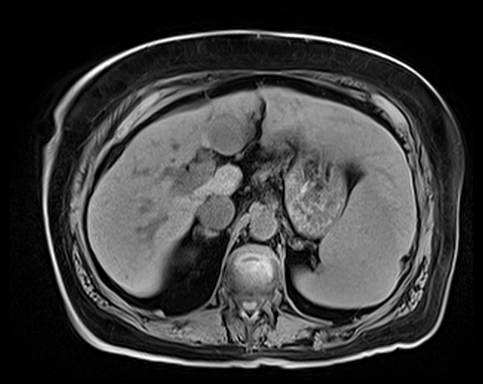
Liver MRI, transverse image.
Unenhanced T1 fat-sat.
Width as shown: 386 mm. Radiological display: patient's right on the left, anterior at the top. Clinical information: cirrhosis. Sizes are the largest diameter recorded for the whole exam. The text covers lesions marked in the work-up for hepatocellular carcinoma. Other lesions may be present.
Description: This image shows a 44 mm lesion in segment IV. It has low signal on pre-contrast T1.
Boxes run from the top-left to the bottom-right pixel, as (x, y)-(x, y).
Position of the lesion: (209, 114)-(254, 153).